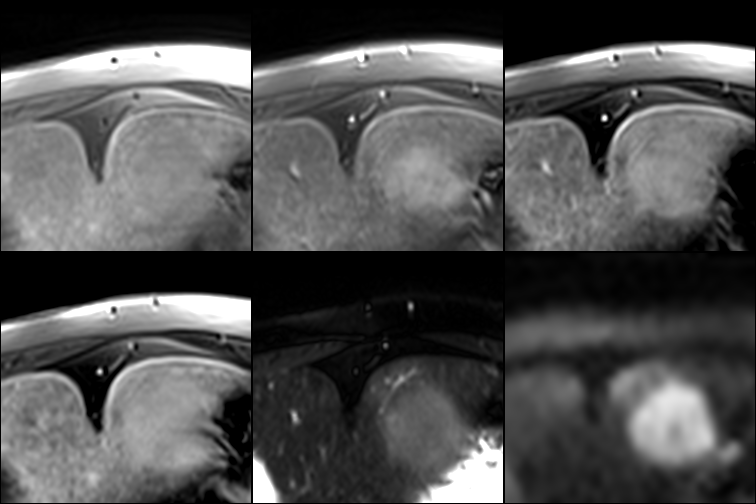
MRI abdomen, liver protocol with an extracellular gadolinium agent, a panel of six enlarged axial views of the same region.
Tiles from left to right. Upper row: pre-contrast T1; arterial phase; portal venous phase. Lower row: delayed phase; fat-suppressed T2; high-b DWI.
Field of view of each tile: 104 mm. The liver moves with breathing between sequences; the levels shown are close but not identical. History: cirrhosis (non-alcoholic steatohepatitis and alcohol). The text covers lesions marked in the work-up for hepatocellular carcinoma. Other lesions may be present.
Description: A 4.2 cm mass in segment 3 is seen. It is about isointense to the liver on pre-contrast T1. It shows arterial phase hyperenhancement. It has nearly the same signal as the liver in the portal venous phase. It has nearly the same signal as the liver in the delayed phase. It is hyperintense on T2. It is much brighter than the liver on high b-value diffusion. An enhancing capsule was recorded for this lesion. Washout was recorded for this lesion and is subtle at most on these views.
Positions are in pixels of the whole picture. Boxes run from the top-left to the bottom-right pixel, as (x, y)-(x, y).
Position of the mass on the arterial phase tile: (387, 152)-(465, 215).
Summary: 4.2 cm segment 3 mass. LI-RADS LR-5. Diagnosed as hepatocellular carcinoma on imaging.